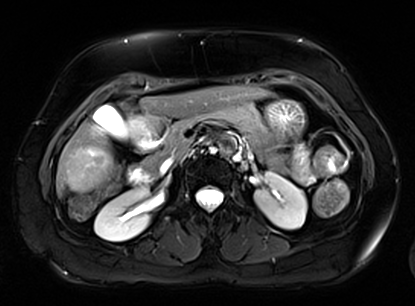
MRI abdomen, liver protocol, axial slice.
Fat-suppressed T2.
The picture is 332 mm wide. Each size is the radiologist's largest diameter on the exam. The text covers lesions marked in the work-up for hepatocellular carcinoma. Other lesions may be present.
There is a 47 mm segment 5 observation. It is slightly brighter than the liver on T2.
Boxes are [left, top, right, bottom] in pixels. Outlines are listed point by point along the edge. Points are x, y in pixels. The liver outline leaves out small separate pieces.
The outline of the observation runs through 85,147 94,147 110,155 111,169 108,175 96,187 91,190 79,192 68,185 67,165 71,157.
Bounding box of the liver: [57, 118, 113, 197]. A separate part of the liver in this plane: [141, 86, 272, 116].